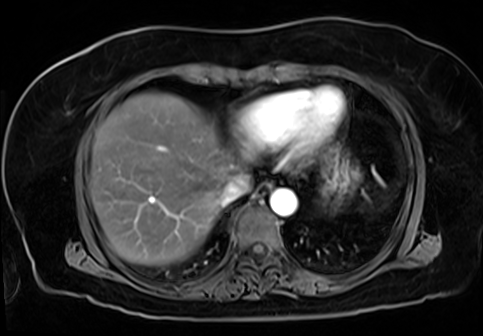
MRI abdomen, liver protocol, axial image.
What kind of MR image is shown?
Arterial phase T1 with fat suppression.
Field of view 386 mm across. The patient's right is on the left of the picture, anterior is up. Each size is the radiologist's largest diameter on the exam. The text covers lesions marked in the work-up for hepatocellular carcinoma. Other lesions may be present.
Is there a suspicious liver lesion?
This patient had no HCC. Chronic liver disease without cirrhosis.
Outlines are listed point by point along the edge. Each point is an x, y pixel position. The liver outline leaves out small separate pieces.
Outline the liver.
Liver outline: 148,95 167,96 193,106 203,117 211,122 217,138 237,157 242,168 242,173 229,180 221,190 217,200 217,213 214,221 198,245 184,256 161,262 136,262 126,259 119,254 106,236 106,231 97,211 93,192 93,162 96,145 106,122 127,100.